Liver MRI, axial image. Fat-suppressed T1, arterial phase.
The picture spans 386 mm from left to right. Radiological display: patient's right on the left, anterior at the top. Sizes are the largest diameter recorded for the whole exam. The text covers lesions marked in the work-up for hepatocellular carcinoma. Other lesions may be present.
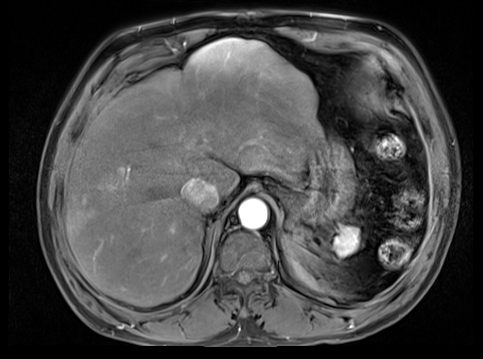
- Findings: There is a 21 mm observation in segment 8. It is about isointense to the liver in the arterial phase. Arterial phase hyperenhancement was recorded for this lesion but is not obvious on this image.
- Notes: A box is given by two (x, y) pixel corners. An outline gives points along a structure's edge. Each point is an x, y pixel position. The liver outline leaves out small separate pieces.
- Position: Position of the observation: (75, 190)-(93, 208).
- Impression: Reading of the full exam: LI-RADS LR-5. HCC by imaging criteria.
The outline of the liver runs through (225, 42) (243, 42) (246, 45) (258, 45) (308, 84) (313, 97) (310, 124) (312, 135) (303, 152) (303, 169) (299, 177) (272, 172) (248, 171) (228, 159) (211, 155) (210, 159) (234, 175) (236, 180) (226, 191) (223, 191) (208, 177) (194, 174) (184, 179) (177, 188) (177, 197) (187, 206) (200, 213) (201, 232) (196, 249) (195, 263) (189, 279) (172, 295) (156, 301) (143, 303) (115, 293) (102, 285) (84, 264) (71, 226) (70, 191) (75, 164) (81, 148) (95, 124) (126, 94) (165, 72) (172, 72) (180, 79) (185, 77) (197, 55) (214, 45).